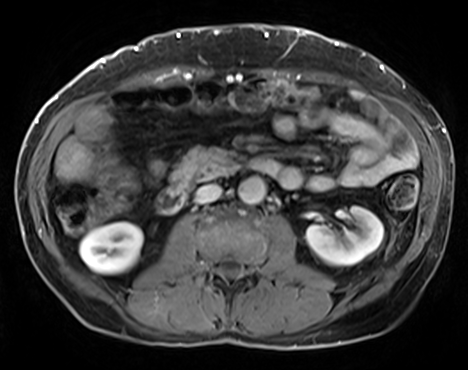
Hepatic MRI, axial image.
Fat-suppressed T1, arterial phase.
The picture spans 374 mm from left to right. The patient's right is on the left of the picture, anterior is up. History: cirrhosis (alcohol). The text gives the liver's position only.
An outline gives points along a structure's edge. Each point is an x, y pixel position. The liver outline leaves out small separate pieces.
The liver's border passes through 94,107 102,109 105,112 110,120 110,126 108,130 99,137 90,137 79,141 91,154 90,161 81,172 77,174 65,174 60,167 60,155 63,145 69,138 76,134 80,128 83,117.